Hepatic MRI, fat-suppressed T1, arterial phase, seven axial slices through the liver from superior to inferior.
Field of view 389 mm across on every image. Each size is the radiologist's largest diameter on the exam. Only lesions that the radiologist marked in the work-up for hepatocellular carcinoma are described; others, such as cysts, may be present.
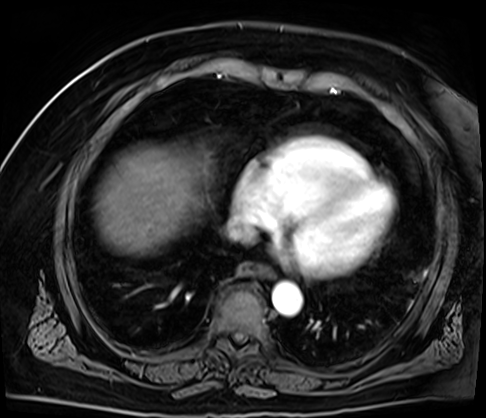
1.
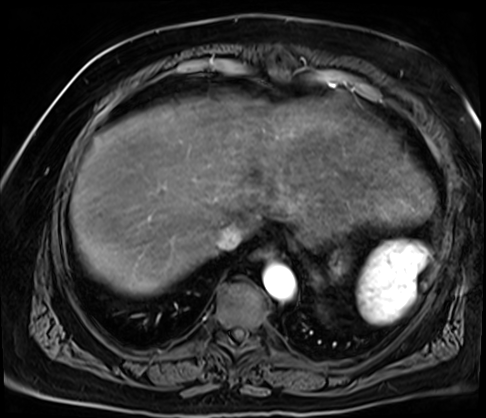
2.
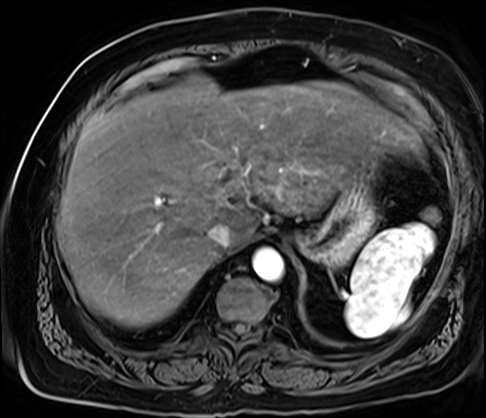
3.
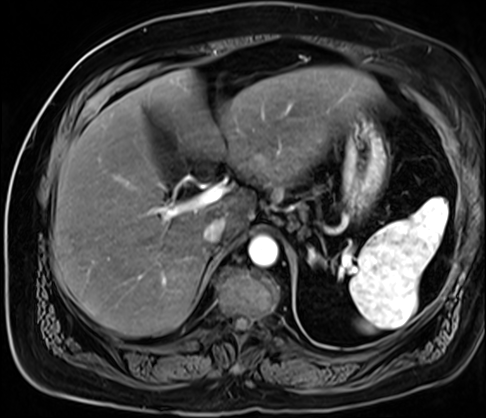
4.
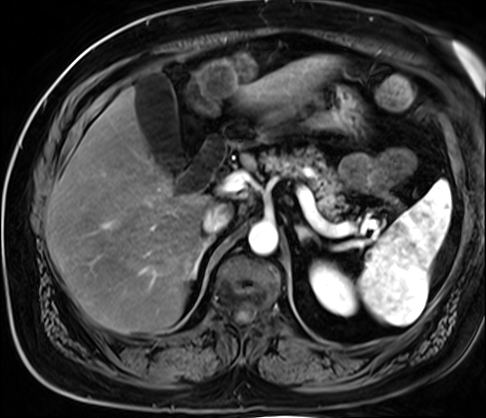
5.
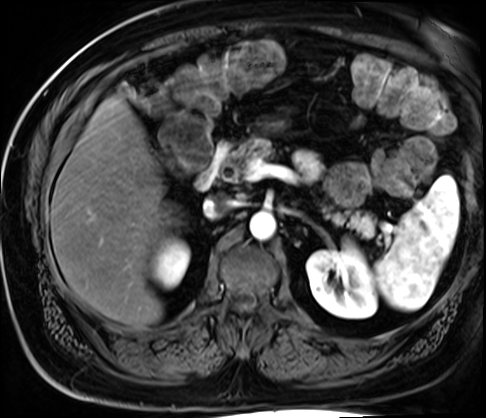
6.
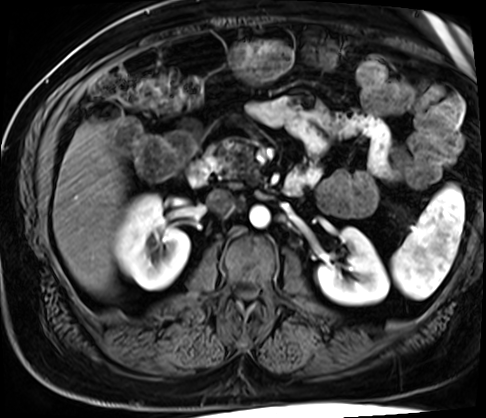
7.
This patient had no HCC. Chronic liver disease without cirrhosis.